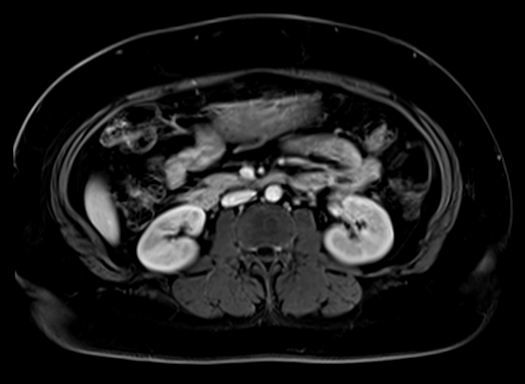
Hepatic MRI, axial image.
Portal venous phase T1 with fat suppression.
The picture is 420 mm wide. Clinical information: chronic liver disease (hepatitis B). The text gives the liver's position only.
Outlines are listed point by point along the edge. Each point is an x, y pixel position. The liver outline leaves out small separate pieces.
The liver's border passes through (95, 176) (99, 177) (107, 185) (109, 199) (114, 206) (114, 240) (108, 240) (108, 238) (97, 229) (90, 220) (89, 213) (85, 205) (90, 179).